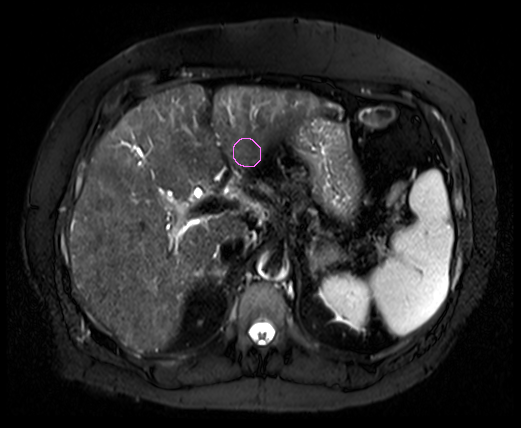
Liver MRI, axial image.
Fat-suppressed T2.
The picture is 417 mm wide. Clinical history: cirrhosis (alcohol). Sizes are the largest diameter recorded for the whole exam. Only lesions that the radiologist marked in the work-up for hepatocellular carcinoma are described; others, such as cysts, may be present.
Findings: This image shows a 25 mm segment III nodule. It has nearly the same signal as the liver on T2.
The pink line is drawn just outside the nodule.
IMPRESSION: Reading of the full exam: LR-5, definitely HCC. HCC by imaging criteria.